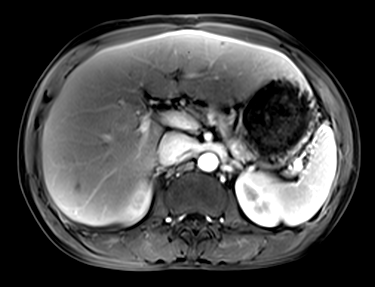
Liver MRI, axial slice.
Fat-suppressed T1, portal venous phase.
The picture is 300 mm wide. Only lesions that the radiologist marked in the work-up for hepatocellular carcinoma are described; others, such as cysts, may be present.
A 14 mm segment 5 lesion is seen. It is partly darker than the liver in the portal venous phase (subtle washout). This slice passes off its center.
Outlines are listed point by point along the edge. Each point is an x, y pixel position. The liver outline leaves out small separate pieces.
The liver's border passes through (156, 32) (218, 32) (231, 37) (242, 38) (246, 41) (269, 44) (275, 47) (288, 60) (295, 63) (309, 77) (310, 88) (307, 91) (298, 89) (287, 76) (269, 77) (263, 80) (254, 92) (240, 98) (227, 110) (204, 111) (201, 114) (201, 119) (202, 124) (206, 129) (198, 137) (198, 148) (193, 156) (188, 159) (168, 160) (164, 163) (158, 164) (156, 168) (156, 196) (146, 213) (129, 229) (96, 230) (84, 227) (80, 224) (72, 223) (64, 217) (47, 190) (46, 177) (41, 164) (41, 140) (43, 138) (44, 120) (53, 104) (58, 99) (63, 98) (62, 93) (69, 82) (72, 72) (86, 56) (89, 56) (101, 47) (123, 38) (130, 37) (132, 35) (154, 34).